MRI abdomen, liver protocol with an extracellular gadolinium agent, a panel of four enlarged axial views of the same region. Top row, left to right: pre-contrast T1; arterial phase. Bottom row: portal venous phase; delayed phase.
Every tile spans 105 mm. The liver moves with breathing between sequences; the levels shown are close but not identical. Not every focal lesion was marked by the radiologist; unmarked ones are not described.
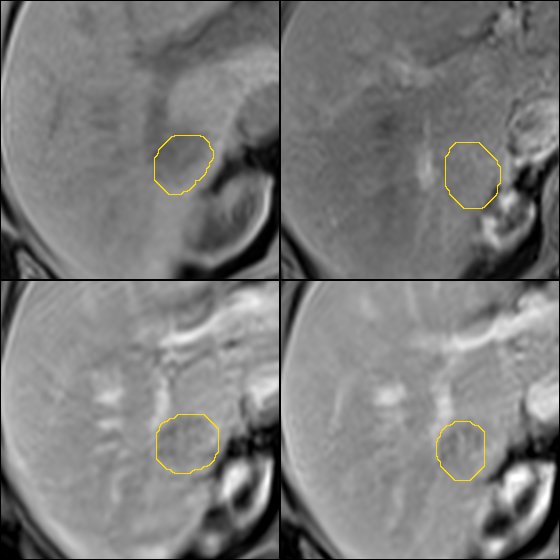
This image shows a 30 mm mass in segment 7. It is hypointense on pre-contrast T1. It enhances slightly more than the liver in the arterial phase. It washes out in the portal venous phase. It washes out in the delayed phase.
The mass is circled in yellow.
Also recorded: fat in the lesion. LR-5 (definitely HCC). Biopsy showed well differentiated hepatocellular carcinoma.